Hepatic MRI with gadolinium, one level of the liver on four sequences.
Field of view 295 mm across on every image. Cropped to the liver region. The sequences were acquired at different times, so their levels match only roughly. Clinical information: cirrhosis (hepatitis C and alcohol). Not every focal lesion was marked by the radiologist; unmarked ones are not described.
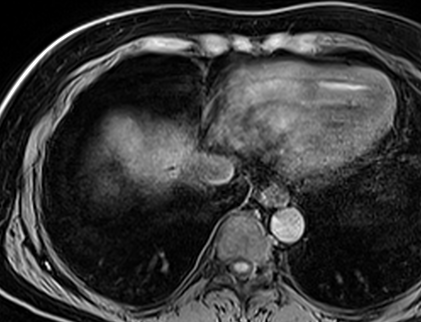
(1/4) Fat-suppressed T1 before contrast. The observation of 12 mm in segment 4 has no correlate on pre-contrast T1.
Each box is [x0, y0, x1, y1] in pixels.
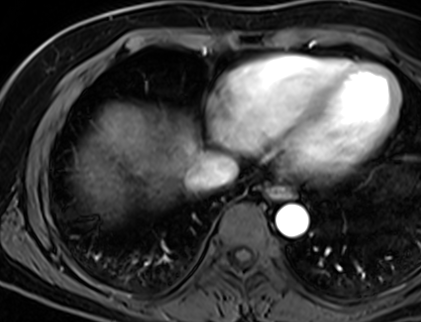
(2/4) Arterial phase T1 with fat suppression. The observation enhances more than the liver in the arterial phase. Bounding box of the observation: [183, 140, 195, 155].
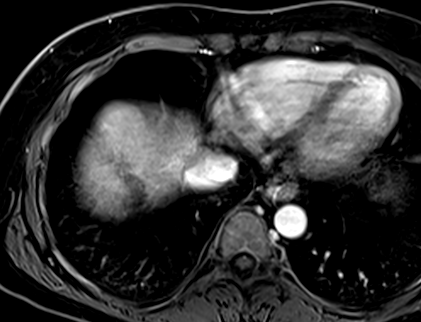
(3/4) T1 fat-sat after contrast, portal venous phase. The observation is not visible in the portal venous phase.
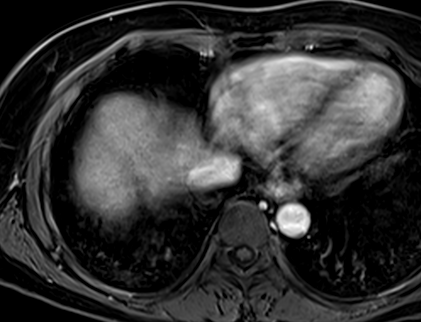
(4/4) T1 fat-sat after contrast, delayed phase. The observation has no correlate in the delayed phase.
Conclusion: Observation of 12 mm in segment 4. LR-4 (probably HCC). The major features alone give LR-3; ancillary features allow a step up to LR-4. Recorded as a presumed dysplastic nodule; not diagnosed as HCC.